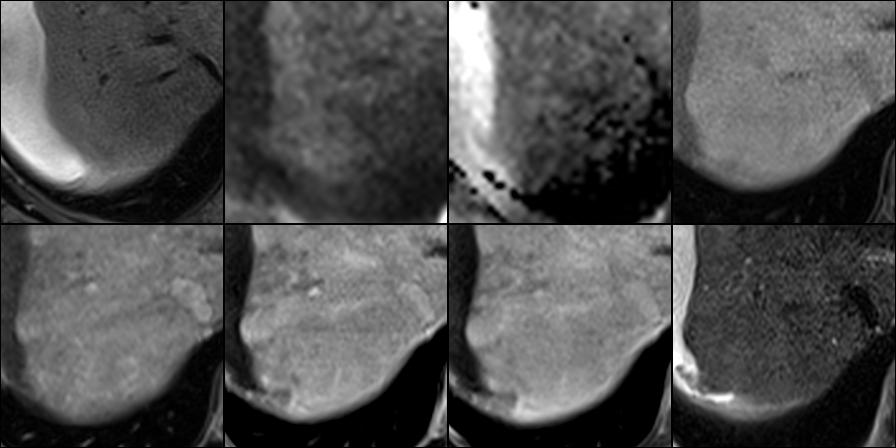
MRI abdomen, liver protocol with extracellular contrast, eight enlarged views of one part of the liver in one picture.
Tiles from left to right. Upper row: fat-suppressed T2; high-b DWI; ADC map; pre-contrast T1. Lower row: arterial phase; portal venous phase; delayed phase; T2 HASTE.
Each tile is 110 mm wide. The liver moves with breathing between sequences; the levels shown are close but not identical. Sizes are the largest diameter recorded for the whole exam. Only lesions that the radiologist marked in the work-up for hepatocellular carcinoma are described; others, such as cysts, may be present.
Summary: No HCC was found on this exam. Known cirrhosis.